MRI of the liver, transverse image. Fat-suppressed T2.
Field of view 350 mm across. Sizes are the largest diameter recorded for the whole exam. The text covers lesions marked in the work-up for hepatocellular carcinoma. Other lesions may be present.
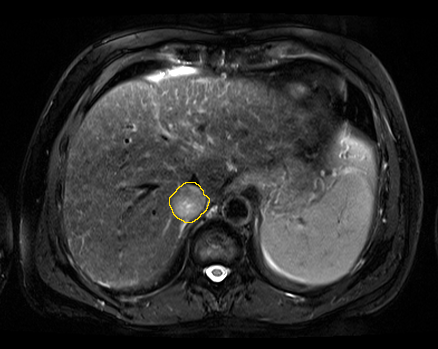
Reading: A 3.2 cm lesion in segment VII is seen. It is hyperintense on T2.
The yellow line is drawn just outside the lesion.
Impression: With all sequences, the radiologist's category is LR-5 (definitely HCC). Biopsy showed moderately differentiated hepatocellular carcinoma.